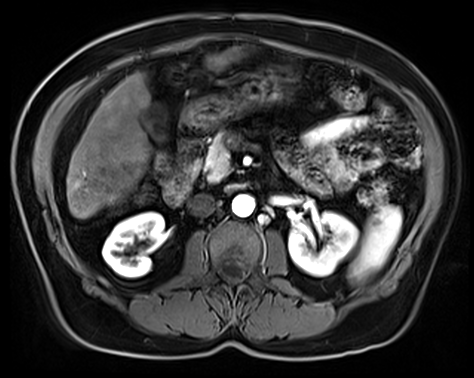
MRI abdomen, liver protocol, transverse image.
Arterial phase T1 with fat suppression.
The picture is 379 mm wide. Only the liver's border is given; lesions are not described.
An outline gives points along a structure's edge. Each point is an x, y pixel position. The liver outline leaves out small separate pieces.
The liver's border passes through (140, 76) (145, 77) (145, 85) (153, 95) (140, 105) (137, 112) (138, 126) (145, 141) (144, 166) (135, 178) (131, 187) (123, 195) (96, 208) (90, 214) (78, 215) (72, 208) (71, 199) (69, 197) (69, 177) (74, 166) (74, 160) (98, 112) (124, 83). A separate part of the liver in this plane: (238, 51) (241, 53) (238, 57) (234, 58) (225, 64) (224, 67) (219, 69) (209, 67) (206, 61) (208, 59) (218, 58) (228, 53).